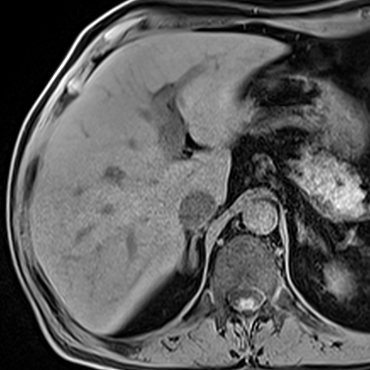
Hepatic MRI with gadolinium, four axial images at one level of the liver.
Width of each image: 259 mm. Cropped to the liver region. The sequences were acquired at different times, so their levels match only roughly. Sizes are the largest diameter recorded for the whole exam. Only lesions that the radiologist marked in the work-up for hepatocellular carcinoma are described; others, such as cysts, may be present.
Image 1 of 4: Unenhanced T1 fat-sat.
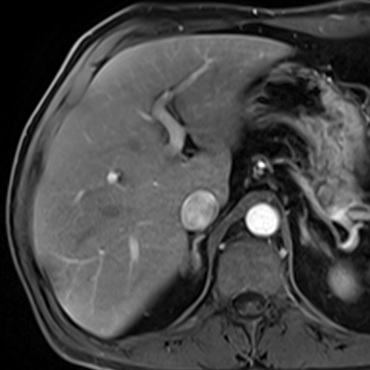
Image 2 of 4: T1 fat-sat after contrast, arterial phase.
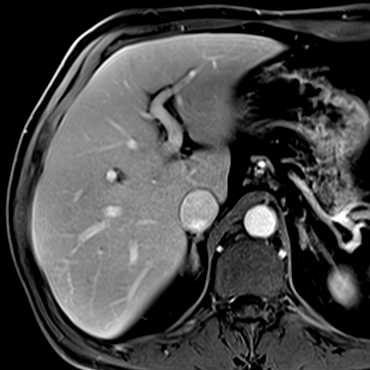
Image 3 of 4: Portal venous phase T1 with fat suppression.
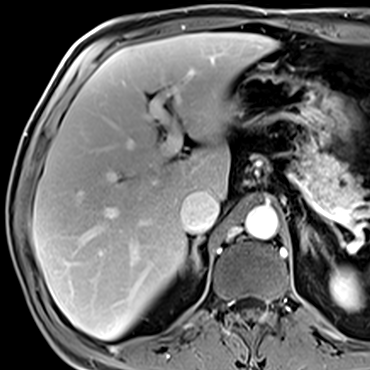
Image 4 of 4: Delayed phase T1 with fat suppression.
Impression: No hepatocellular carcinoma was diagnosed in this patient. The liver is cirrhotic.